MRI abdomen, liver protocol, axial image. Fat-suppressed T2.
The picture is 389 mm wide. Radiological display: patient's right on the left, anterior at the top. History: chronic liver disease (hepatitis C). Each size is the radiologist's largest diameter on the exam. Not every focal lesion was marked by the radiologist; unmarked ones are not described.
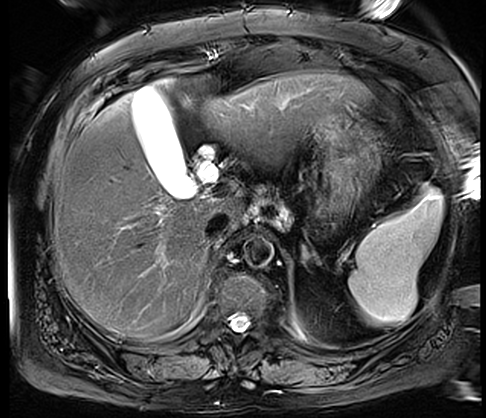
- Impression: This patient had no HCC.
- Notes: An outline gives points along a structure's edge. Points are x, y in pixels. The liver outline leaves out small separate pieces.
Liver outline: 130,97 130,121 132,123 132,132 138,146 144,154 146,163 165,192 174,200 183,200 186,202 199,202 202,200 208,202 211,200 225,200 237,197 240,200 240,213 237,216 226,211 216,211 207,221 204,227 204,234 208,240 207,251 200,273 199,283 196,287 190,305 168,324 153,329 139,330 137,332 122,332 106,324 96,316 75,292 61,262 61,253 58,247 57,227 64,179 70,162 83,137 98,119 120,104 125,98. A separate part of the liver in this plane: 301,72 314,72 317,74 345,74 357,77 371,90 371,100 365,105 354,103 344,109 340,109 320,117 310,127 307,138 296,143 284,161 273,161 266,158 258,158 232,149 211,132 205,123 204,115 199,112 191,112 175,92 170,97 171,112 166,99 154,86 159,81 167,78 197,77 199,75 205,75 205,85 207,87 208,95 211,98 225,99 243,95 264,81 279,80.